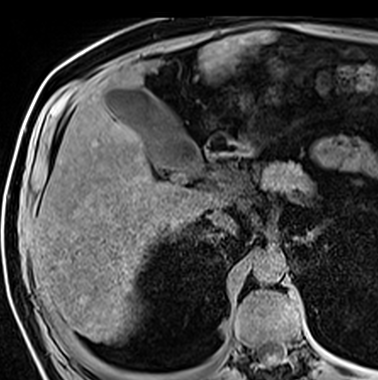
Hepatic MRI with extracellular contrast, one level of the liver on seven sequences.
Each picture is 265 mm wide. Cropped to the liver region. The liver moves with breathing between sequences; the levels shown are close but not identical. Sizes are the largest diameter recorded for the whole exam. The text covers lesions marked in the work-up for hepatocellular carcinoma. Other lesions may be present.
(1/7) Pre-contrast T1 with fat suppression.
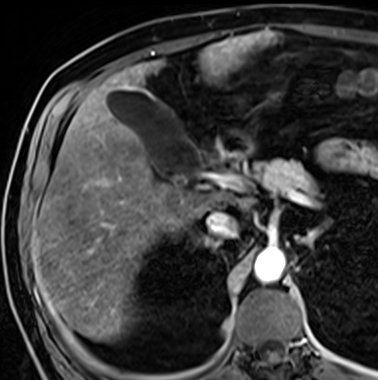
(2/7) Fat-suppressed T1, arterial phase.
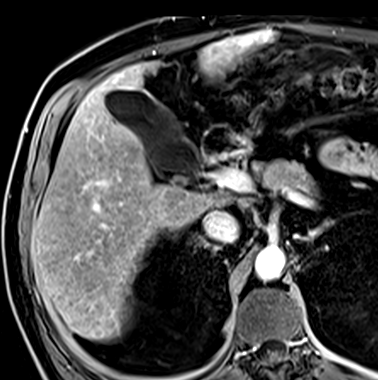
(3/7) Portal venous phase T1 with fat suppression.
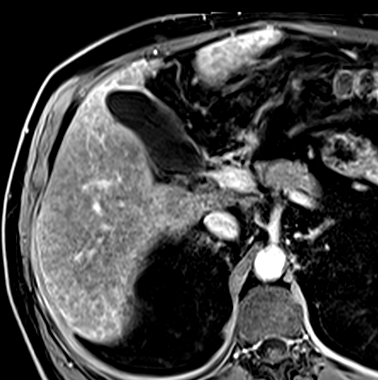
(4/7) Fat-suppressed T1, delayed phase.
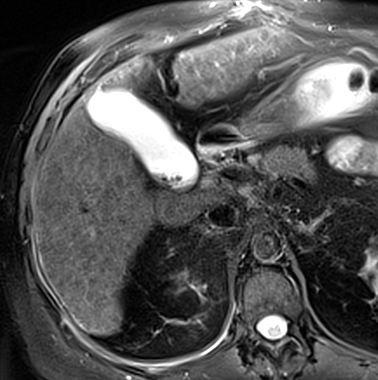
(5/7) T2 with fat suppression.
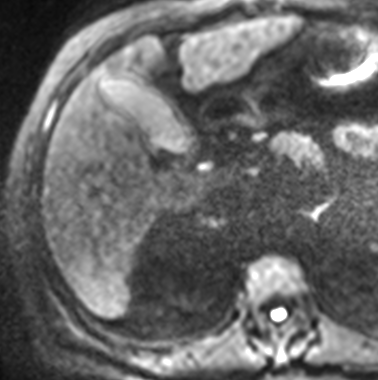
(6/7) DWI at high b-value, b800.
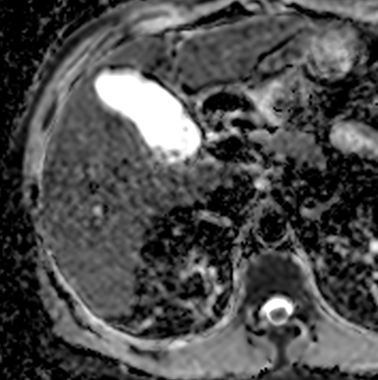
(7/7) Apparent diffusion coefficient map.
This patient had no HCC. Background: cirrhosis.